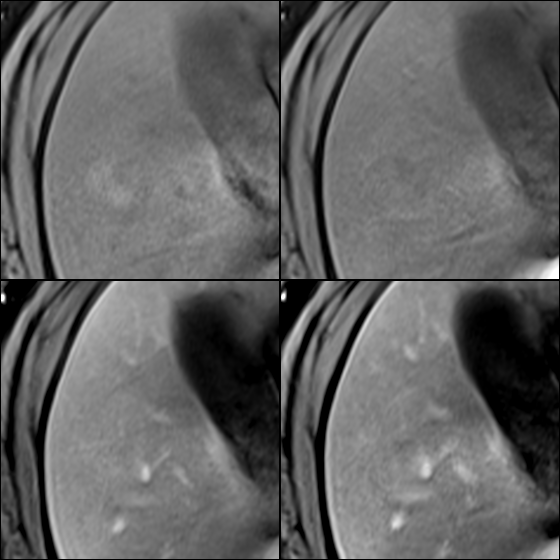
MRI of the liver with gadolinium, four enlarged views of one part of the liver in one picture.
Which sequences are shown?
Tiles from left to right. Upper row: pre-contrast T1; arterial phase. Lower row: portal venous phase; delayed phase.
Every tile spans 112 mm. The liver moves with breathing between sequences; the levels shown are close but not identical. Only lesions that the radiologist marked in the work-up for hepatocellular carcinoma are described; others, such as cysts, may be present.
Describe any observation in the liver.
There is a 24 mm lesion in segment V. It is mildly hyperintense on pre-contrast T1. It cannot be told from the liver in the arterial phase, in the portal venous phase or in the delayed phase.
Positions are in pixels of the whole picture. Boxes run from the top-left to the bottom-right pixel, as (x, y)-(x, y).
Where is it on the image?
On the pre-contrast T1 tile, the lesion lies within (86, 156)-(135, 206).
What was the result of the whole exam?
Lesion of 24 mm in segment V. LI-RADS LR-3. The radiologist's working diagnosis was a dysplastic nodule.